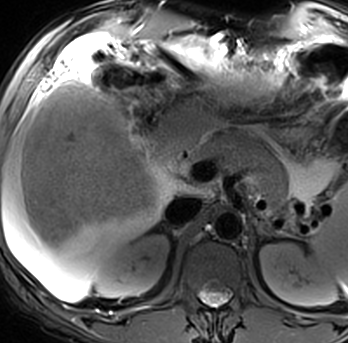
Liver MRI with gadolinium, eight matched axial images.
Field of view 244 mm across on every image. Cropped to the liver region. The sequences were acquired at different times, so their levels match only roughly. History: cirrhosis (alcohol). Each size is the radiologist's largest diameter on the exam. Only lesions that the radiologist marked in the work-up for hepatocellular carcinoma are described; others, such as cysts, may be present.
(1/8) T2 fat-sat. The 18 mm observation in segment 5 is not visible on T2.
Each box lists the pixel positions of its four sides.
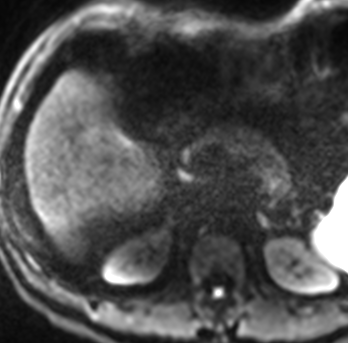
(2/8) DWI at high b-value (b = 800). The observation is slightly brighter than the liver on high b-value diffusion. Position of the observation: left=80, top=129, right=99, bottom=145.
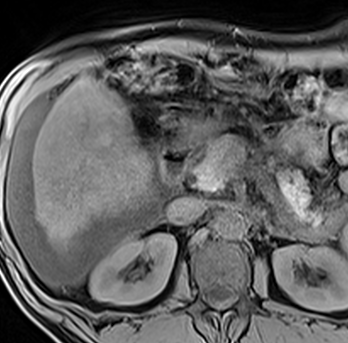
(3/8) Pre-contrast T1 with fat suppression. The observation is mildly hyperintense on pre-contrast T1. Bounding box of the observation: left=99, top=135, right=110, bottom=144.
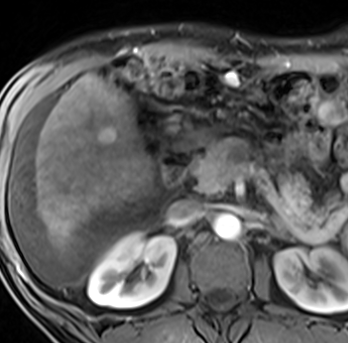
(4/8) First of three arterial acquisitions.
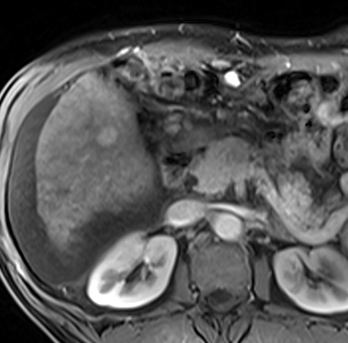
(5/8) Second of three arterial acquisitions.
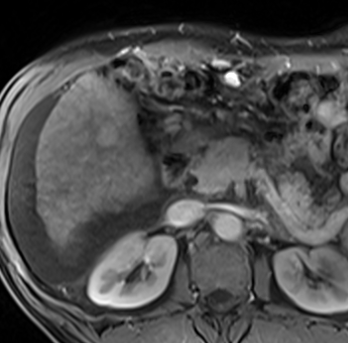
(6/8) Third of three arterial acquisitions. The observation is hyperintense in the arterial phase. Position of the observation: left=96, top=123, right=117, bottom=145.
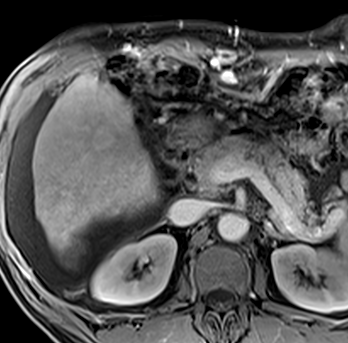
(7/8) T1 fat-sat after contrast, portal venous phase. The observation has nearly the same signal as the liver in the portal venous phase. Position of the observation: left=93, top=132, right=112, bottom=148.
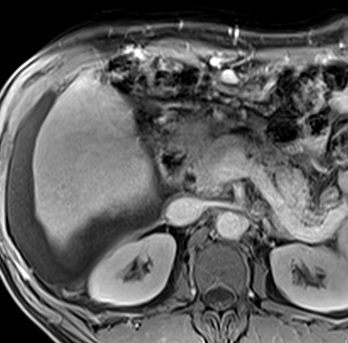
(8/8) Fat-suppressed T1, delayed phase. The observation washes out in the delayed phase. The observation lies within left=101, top=127, right=114, bottom=143.
Reading: The radiologist also recorded an enhancing capsule.
IMPRESSION: 18 mm observation in segment 5. LR-5 (definitely HCC). Diagnosed as hepatocellular carcinoma on imaging.